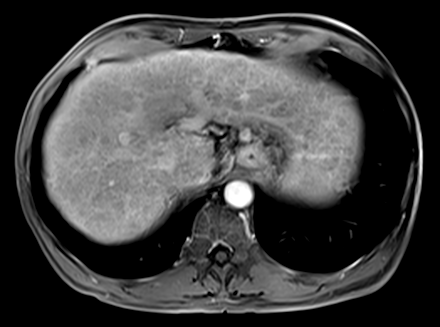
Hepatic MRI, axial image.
Delayed phase T1 with fat suppression.
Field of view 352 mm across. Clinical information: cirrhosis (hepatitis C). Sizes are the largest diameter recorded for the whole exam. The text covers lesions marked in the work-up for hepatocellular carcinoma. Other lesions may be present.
Reading: 17 mm lesion in segment I. It is brighter than the liver in the delayed phase. An enhancing capsule in the delayed phase was recorded for this lesion. Washout in the delayed phase was recorded for this lesion but is not obvious on this image.
Conclusion: On the whole exam it was read as LR-5 (definitely HCC). HCC by imaging criteria.